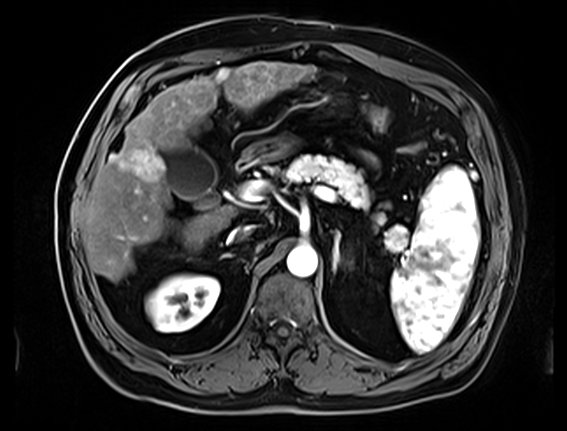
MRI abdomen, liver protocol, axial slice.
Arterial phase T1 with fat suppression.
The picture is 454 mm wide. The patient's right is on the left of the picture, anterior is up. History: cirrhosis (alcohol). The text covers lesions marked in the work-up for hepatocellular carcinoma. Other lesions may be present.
Findings: There is a 48 mm lesion in segment 5. It shows arterial phase hyperenhancement.
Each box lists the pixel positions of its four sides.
Position of the lesion: left=109, top=150, right=164, bottom=181.
Impression: On the whole exam it was read as LR-5 (definitely HCC). Tissue diagnosis: well differentiated HCC.